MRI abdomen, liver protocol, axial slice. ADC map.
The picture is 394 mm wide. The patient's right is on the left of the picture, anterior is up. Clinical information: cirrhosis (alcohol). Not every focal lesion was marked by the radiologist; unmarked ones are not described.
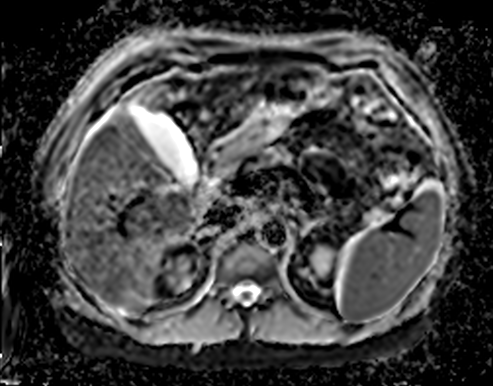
This patient had no HCC.